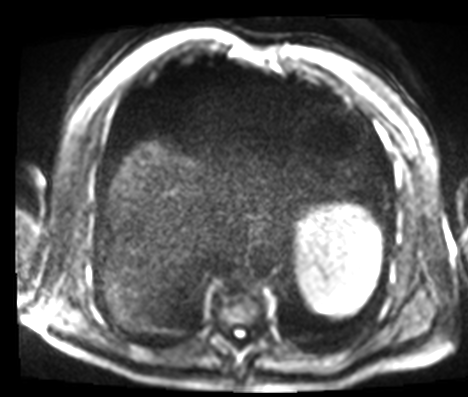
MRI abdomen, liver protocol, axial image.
Diffusion-weighted, high b-value (b = 800 s/mm²).
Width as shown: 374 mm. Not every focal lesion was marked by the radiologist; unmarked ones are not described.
This patient had no HCC. Background: cirrhosis.